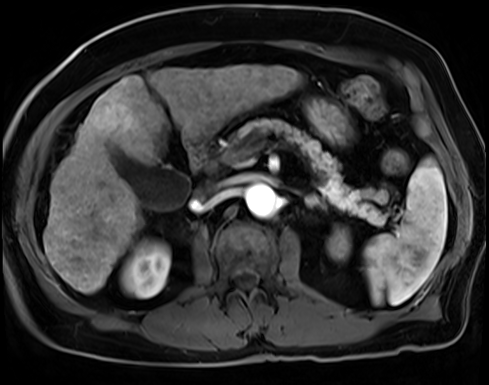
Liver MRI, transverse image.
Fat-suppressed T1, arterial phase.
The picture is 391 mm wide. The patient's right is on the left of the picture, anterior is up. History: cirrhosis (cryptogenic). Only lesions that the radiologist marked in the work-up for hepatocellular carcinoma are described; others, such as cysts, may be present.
FINDINGS: 4.5 cm segment 4 lesion. It shows arterial phase hyperenhancement.
Conclusion: On the whole exam it was read as LR-5, definitely HCC. HCC by imaging criteria.